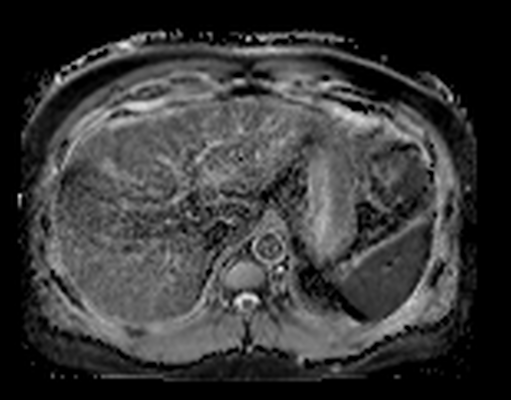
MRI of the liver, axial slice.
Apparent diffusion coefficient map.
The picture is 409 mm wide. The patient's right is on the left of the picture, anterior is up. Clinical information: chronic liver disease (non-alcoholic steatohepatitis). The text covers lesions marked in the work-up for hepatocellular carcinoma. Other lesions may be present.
No hepatocellular carcinoma was diagnosed in this patient.